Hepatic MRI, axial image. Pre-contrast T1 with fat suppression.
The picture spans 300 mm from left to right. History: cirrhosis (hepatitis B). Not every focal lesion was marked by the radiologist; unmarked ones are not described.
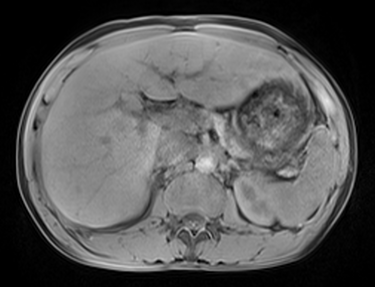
There is a nodule of 14 mm in segment 5. It has nearly the same signal as the liver on pre-contrast T1. It is cut away from its widest part here.
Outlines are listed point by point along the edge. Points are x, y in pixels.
The outline of the nodule runs through (114, 120) (120, 120) (123, 124) (123, 128) (116, 129) (114, 127). On the whole exam it was read as LI-RADS category LR-5 (definitely HCC). Diagnosed as hepatocellular carcinoma on imaging.